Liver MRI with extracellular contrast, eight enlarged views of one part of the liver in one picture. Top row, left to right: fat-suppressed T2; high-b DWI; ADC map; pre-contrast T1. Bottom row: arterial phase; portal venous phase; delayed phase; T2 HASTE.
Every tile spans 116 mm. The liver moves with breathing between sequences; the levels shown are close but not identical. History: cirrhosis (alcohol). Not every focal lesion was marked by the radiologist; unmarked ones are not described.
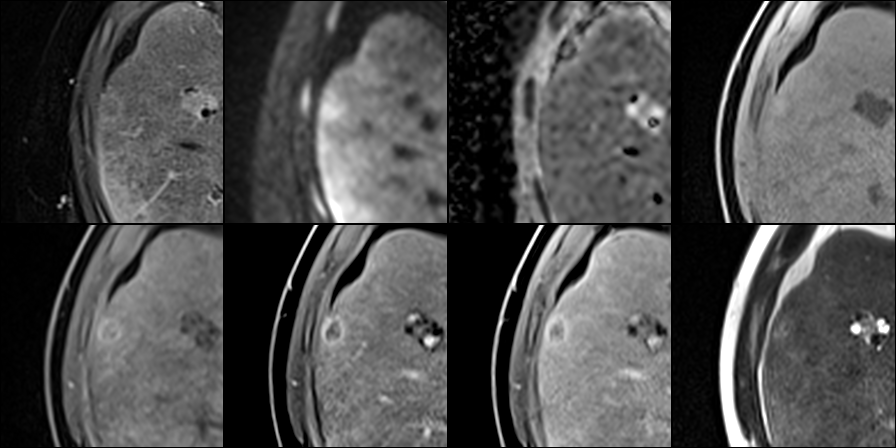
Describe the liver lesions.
This image shows an observation of 15 mm in segment 8. It has nearly the same signal as the liver on T2. It has high signal on high b-value diffusion. It is brighter than the liver on pre-contrast T1. It is hyperintense in the arterial phase. It shows washout in the portal venous phase and is bordered by an enhancing capsule. It is darker than the liver in the delayed phase (washout). It has no correlate on the ADC map.
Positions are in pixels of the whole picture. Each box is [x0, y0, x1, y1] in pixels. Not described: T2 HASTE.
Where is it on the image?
Position of the observation on the arterial phase tile: [98, 319, 121, 342].
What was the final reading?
Observation of 15 mm in segment 8. Major LI-RADS features recorded: arterial phase hyperenhancement, washout and an enhancing capsule. Also recorded: fat in the lesion. LR-5 (definitely HCC). HCC by imaging criteria.